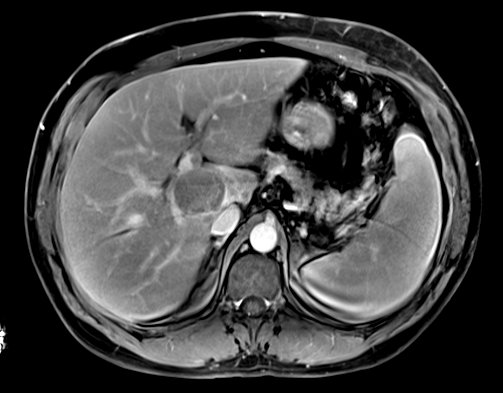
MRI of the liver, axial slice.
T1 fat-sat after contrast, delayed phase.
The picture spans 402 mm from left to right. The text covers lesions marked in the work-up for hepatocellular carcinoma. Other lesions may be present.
Description: Lesion of 7.0 cm in segment 1. It is darker than the liver in the delayed phase (washout) and is bordered by an enhancing capsule.
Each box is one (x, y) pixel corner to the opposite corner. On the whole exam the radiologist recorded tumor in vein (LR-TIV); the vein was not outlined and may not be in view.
Position of the lesion: (173, 154) to (255, 219).
Summary: Recorded as hepatocellular carcinoma.